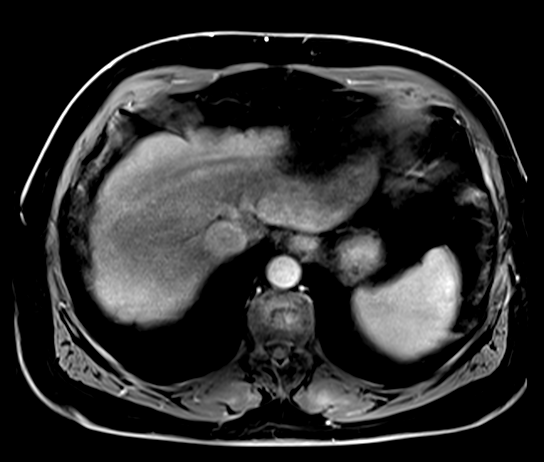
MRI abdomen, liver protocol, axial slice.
Portal venous phase T1 with fat suppression.
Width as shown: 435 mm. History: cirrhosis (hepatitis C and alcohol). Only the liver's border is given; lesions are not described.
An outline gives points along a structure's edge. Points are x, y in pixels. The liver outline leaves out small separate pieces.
Liver outline: (260, 133) (274, 133) (281, 136) (293, 160) (316, 180) (340, 171) (360, 168) (370, 160) (372, 173) (367, 187) (350, 209) (336, 216) (323, 229) (302, 229) (286, 226) (276, 222) (264, 221) (256, 214) (252, 214) (252, 217) (264, 232) (250, 242) (250, 235) (237, 216) (226, 216) (224, 214) (213, 216) (200, 232) (200, 249) (204, 259) (209, 264) (210, 270) (180, 308) (169, 317) (148, 325) (126, 320) (114, 311) (107, 304) (102, 294) (96, 261) (96, 236) (94, 234) (99, 199) (104, 187) (114, 173) (136, 148) (153, 136) (171, 136) (183, 143) (191, 139) (202, 139) (212, 143) (220, 139) (251, 136).